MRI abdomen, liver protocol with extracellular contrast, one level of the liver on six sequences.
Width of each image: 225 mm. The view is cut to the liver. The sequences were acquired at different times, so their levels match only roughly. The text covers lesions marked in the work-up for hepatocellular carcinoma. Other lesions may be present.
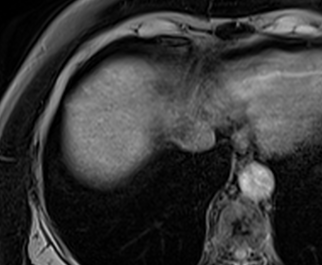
(1/6) Fat-suppressed T1 before contrast. The 13 mm lesion in segment 8 has no correlate on pre-contrast T1.
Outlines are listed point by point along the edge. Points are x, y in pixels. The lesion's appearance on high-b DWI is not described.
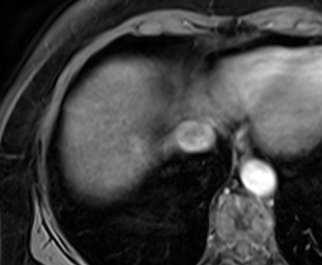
(2/6) Fat-suppressed T1, arterial phase. The lesion shows arterial phase hyperenhancement. Outline of the lesion: 132,138 139,138 140,140 141,148 138,151 134,150 135,145 131,142.
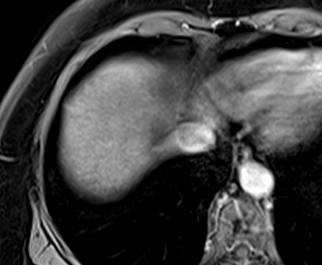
(3/6) Portal venous phase T1 with fat suppression. The lesion is not visible in the portal venous phase.
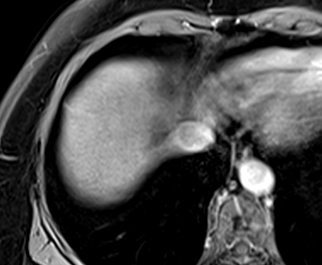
(4/6) Fat-suppressed T1, delayed phase. The lesion cannot be told from the liver in the delayed phase.
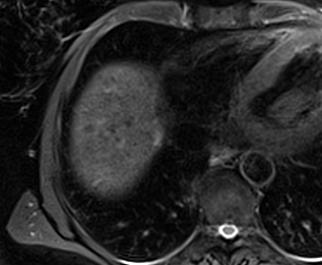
(5/6) Fat-suppressed T2. The lesion cannot be told from the liver on T2.
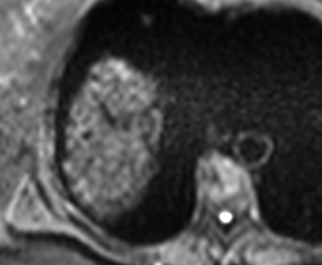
(6/6) DWI at high b-value (b = 800 s/mm²).
{"findings": "It is small, is seen only after contrast and enhances in the arterial phase without washout, which fits nodule-like arterial phase hyperenhancement (NAPH).", "impression": "Lesion of 13 mm in segment 8. LI-RADS category LR-3 (intermediate probability of malignancy). The radiologist's working diagnosis was a dysplastic nodule."}